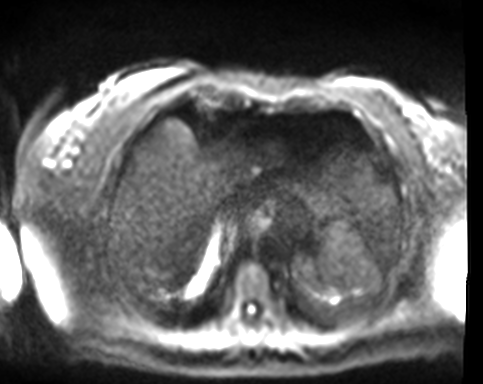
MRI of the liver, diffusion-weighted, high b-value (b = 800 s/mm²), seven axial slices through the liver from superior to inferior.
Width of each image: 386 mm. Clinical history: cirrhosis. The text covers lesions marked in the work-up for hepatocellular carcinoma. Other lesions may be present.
Image 1 of 7
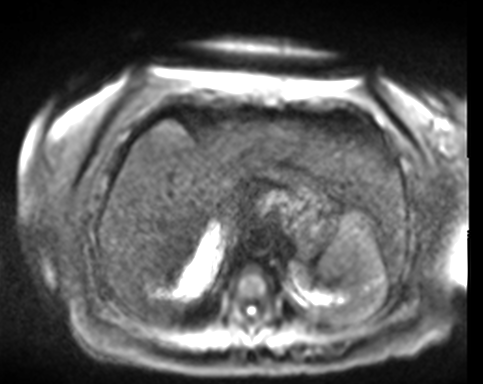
Image 2 of 7
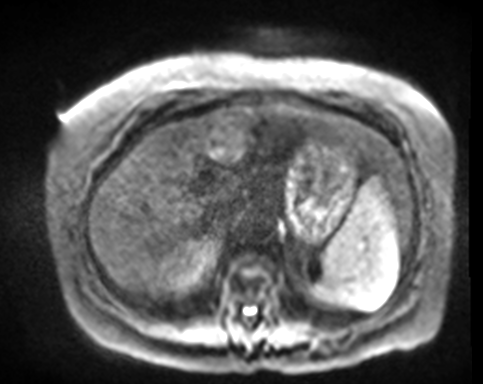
Image 3 of 7: An observation of 4.4 cm in segment 4 is brighter than the liver on high b-value diffusion.
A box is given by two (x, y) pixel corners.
Bounding box of the observation in segment 4: (206, 126)-(253, 164).
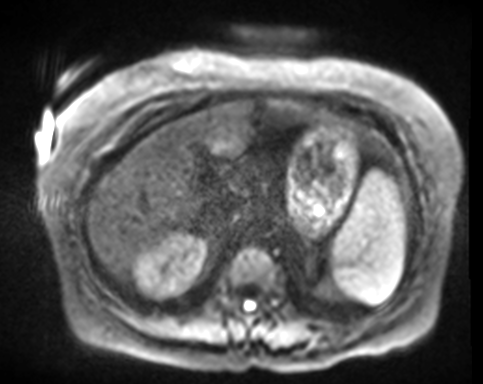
Image 4 of 7: The observation in segment 4 is seen again. The observation in segment 4 lies within (206, 124)-(252, 159).
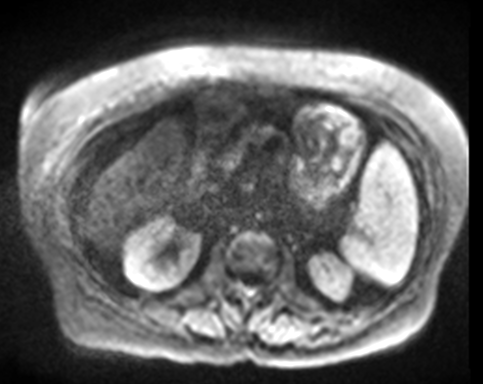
Image 5 of 7
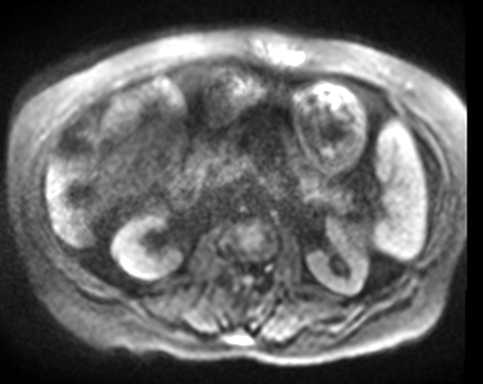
Image 6 of 7
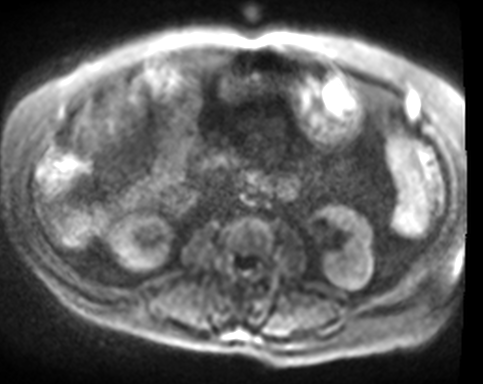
Image 7 of 7
Findings: The observation of 1.2 cm in segment 7 cannot be told from the liver on high b-value diffusion.
Conclusion: Marked on the whole exam (two): 1.2 cm observation in segment 7, LR-4, presumed dysplastic nodule; observation of 4.4 cm in segment 4, LR-5, HCC by imaging. Recorded pattern: single tumor; Barcelona criteria: early stage. Background liver as recorded for the exam: moderate cirrhotic distortion and varices as a sign of portal hypertension.